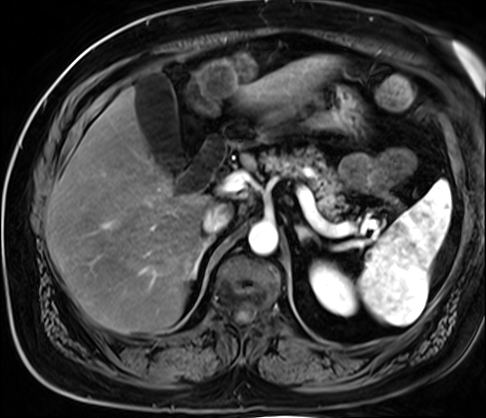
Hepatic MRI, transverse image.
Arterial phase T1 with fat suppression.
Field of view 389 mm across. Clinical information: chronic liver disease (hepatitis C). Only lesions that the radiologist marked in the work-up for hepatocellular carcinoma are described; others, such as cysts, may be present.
No hepatocellular carcinoma was diagnosed in this patient.
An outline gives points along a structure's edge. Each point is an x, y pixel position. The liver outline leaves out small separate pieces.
The liver's border passes through (131, 89) (133, 90) (131, 110) (136, 121) (143, 146) (150, 159) (168, 179) (170, 194) (174, 197) (203, 195) (208, 199) (208, 201) (203, 210) (195, 243) (188, 258) (186, 267) (187, 294) (176, 319) (171, 323) (162, 325) (126, 327) (115, 325) (98, 318) (84, 305) (69, 277) (59, 263) (51, 246) (50, 219) (53, 200) (73, 159) (101, 118) (122, 95). A separate part of the liver in this plane: (319, 56) (338, 58) (342, 63) (328, 76) (293, 100) (275, 105) (265, 105) (249, 101) (243, 96) (242, 88) (250, 86) (294, 62).